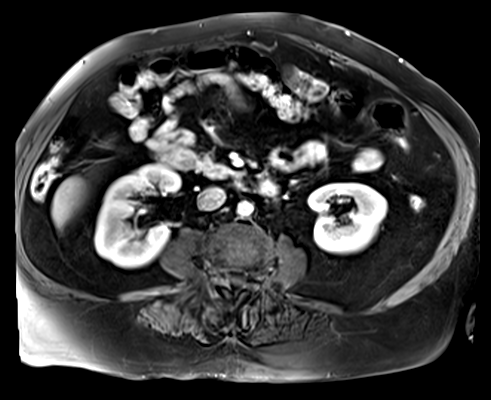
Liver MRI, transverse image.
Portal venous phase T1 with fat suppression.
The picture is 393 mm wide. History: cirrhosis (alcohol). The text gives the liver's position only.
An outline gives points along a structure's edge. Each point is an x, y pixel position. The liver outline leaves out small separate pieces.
The outline of the liver runs through 89,168 89,172 91,174 91,196 89,201 84,209 74,214 69,219 66,235 58,236 50,225 50,199 52,194 73,176.